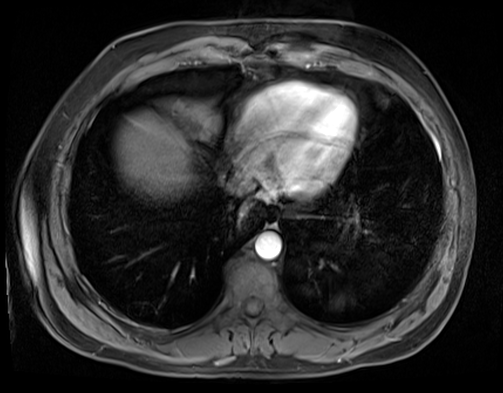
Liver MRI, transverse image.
Fat-suppressed T1, arterial phase.
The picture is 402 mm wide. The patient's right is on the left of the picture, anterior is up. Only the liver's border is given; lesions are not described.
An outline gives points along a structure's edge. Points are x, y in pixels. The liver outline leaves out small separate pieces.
Liver outline: 137,112 151,112 166,118 173,123 183,135 188,145 204,162 199,178 180,198 176,200 167,203 160,203 143,195 128,182 121,169 119,161 120,130 126,120.